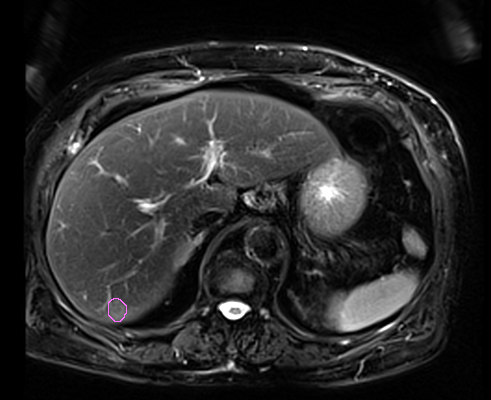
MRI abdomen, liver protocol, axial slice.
T2 fat-sat.
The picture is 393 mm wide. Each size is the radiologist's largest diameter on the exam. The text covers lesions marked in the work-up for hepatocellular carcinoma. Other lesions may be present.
There is a nodule of 16 mm in segment VII. It has high signal on T2.
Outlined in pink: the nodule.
On the whole exam it was read as LR-5, definitely HCC. HCC by imaging criteria.